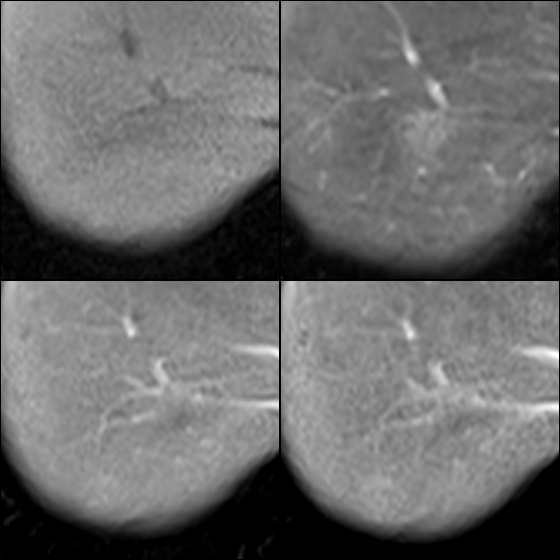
Liver MRI with gadolinium, a panel of four enlarged axial views of the same region.
Tiles from left to right. Upper row: pre-contrast T1; arterial phase. Lower row: portal venous phase; delayed phase.
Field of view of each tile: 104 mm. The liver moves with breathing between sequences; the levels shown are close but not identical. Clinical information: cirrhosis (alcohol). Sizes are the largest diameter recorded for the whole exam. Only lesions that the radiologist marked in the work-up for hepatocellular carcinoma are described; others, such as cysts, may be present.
FINDINGS: There is a 30 mm segment VII mass. It is hypointense on pre-contrast T1. It enhances more than the liver in the arterial phase. It is partly darker than the liver in the portal venous phase (subtle washout). It is about isointense to the liver in the delayed phase. An enhancing capsule was recorded for this lesion. These views pass off its widest part.
Impression: Mass of 30 mm in segment VII. Major LI-RADS features recorded: arterial phase hyperenhancement, washout and an enhancing capsule. LI-RADS LR-5. Biopsy: poorly differentiated hepatocellular carcinoma.